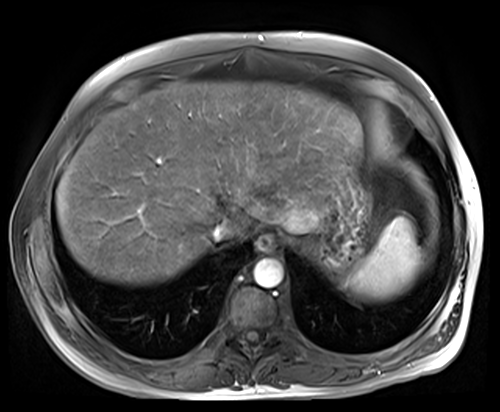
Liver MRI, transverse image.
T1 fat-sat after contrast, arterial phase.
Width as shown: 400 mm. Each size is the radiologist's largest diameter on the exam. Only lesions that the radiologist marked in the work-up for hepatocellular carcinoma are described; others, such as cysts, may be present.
Description: There is a 2.8 cm segment 2 observation. It shows arterial phase hyperenhancement.
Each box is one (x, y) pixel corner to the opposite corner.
Bounding box of the observation: (280, 210) to (319, 232).
Summary: With all sequences, the radiologist's category is LR-5 (definitely HCC). Diagnosed as hepatocellular carcinoma on imaging.